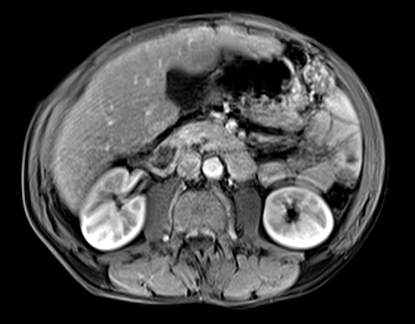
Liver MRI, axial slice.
T1 fat-sat after contrast, portal venous phase.
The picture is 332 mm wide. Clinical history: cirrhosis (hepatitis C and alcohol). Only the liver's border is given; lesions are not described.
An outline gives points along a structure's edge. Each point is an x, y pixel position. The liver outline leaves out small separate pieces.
The liver's border passes through 222,31 231,32 238,37 254,38 258,41 269,41 276,47 276,49 269,52 249,52 245,49 227,43 217,43 212,50 212,62 205,67 185,68 185,66 181,64 173,64 166,67 160,76 160,93 162,98 172,109 174,117 165,123 158,130 156,135 138,147 122,148 111,153 106,161 89,175 88,181 83,187 79,197 74,205 71,205 65,196 58,175 59,154 65,135 77,114 78,108 92,88 96,77 115,60 127,54 144,50 175,35 182,34 184,32 211,32 215,35 220,35.